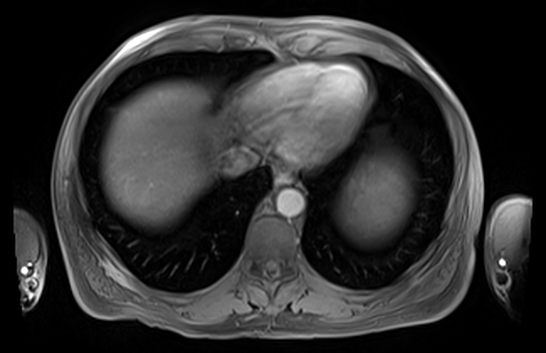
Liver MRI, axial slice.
Fat-suppressed T1, arterial phase.
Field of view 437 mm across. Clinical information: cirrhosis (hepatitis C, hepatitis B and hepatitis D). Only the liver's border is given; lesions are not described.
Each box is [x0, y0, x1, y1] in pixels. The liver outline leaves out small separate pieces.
The liver lies within [106, 82, 239, 234].